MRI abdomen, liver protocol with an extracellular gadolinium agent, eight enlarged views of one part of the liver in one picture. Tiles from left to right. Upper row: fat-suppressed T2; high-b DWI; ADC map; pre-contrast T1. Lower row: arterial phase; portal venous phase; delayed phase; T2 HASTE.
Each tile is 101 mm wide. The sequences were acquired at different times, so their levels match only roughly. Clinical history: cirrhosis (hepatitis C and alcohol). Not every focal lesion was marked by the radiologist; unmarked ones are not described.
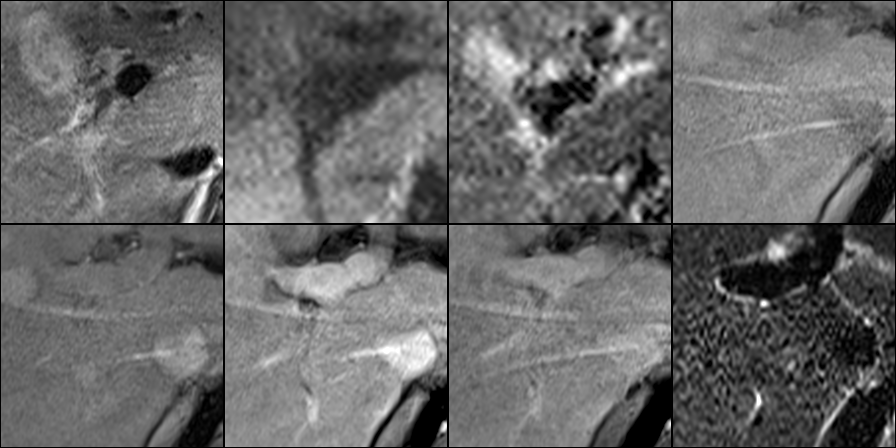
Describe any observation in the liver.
An observation of 1.1 cm in segment 6 is seen. It has nearly the same signal as the liver on pre-contrast T1. It enhances more than the liver in the arterial phase. It has no correlate on high b-value diffusion, on the ADC map, in the portal venous phase or in the delayed phase. There is no restricted diffusion.
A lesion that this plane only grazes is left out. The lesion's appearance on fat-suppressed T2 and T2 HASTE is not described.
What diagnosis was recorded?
Observation of 1.1 cm in segment 6. LI-RADS category LR-3 (intermediate probability of malignancy). The radiologist's working diagnosis was a dysplastic nodule.